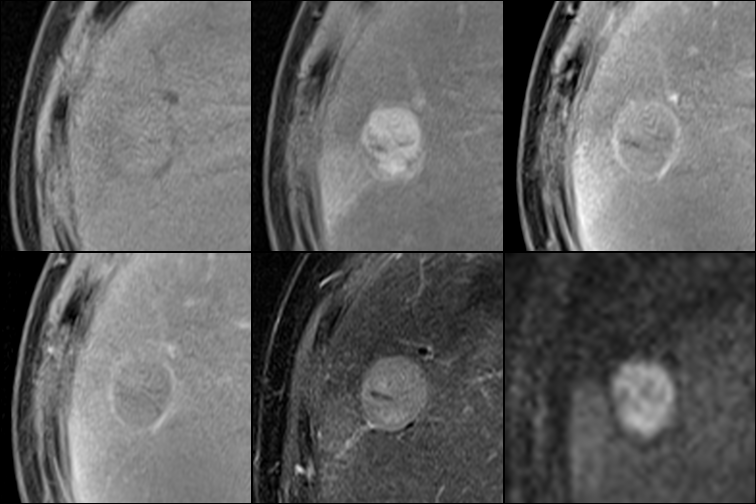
Liver MRI with an extracellular gadolinium agent, a panel of six enlarged axial views of the same region.
Tiles from left to right. Upper row: pre-contrast T1; arterial phase; portal venous phase. Lower row: delayed phase; fat-suppressed T2; high-b DWI.
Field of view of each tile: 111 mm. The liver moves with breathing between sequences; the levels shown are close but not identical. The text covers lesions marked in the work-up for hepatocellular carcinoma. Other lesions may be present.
FINDINGS: This image shows a mass of 37 mm in segment VIII. It is about isointense to the liver on pre-contrast T1. It enhances more than the liver in the arterial phase. It is about isointense to the liver in the portal venous phase and has an enhancing capsule. It washes out in the delayed phase. It is hyperintense on T2.
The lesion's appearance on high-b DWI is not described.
Conclusion: 37 mm segment VIII mass. LR-5 (definitely HCC). Biopsy showed moderately differentiated hepatocellular carcinoma. Also in view: a 21 mm segment VIII nodule (LR-5, HCC by imaging).